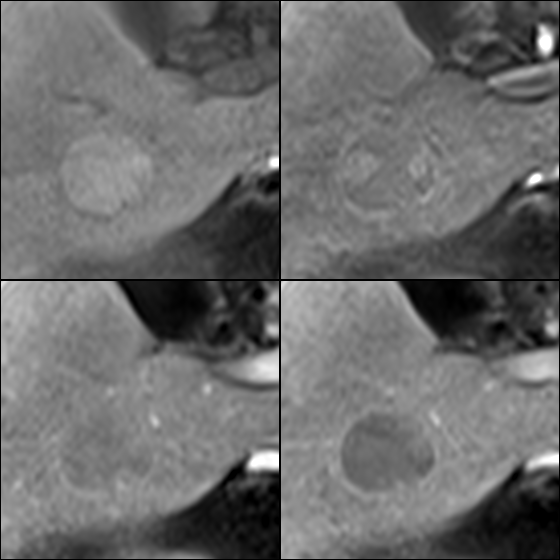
Hepatic MRI with gadolinium, four enlarged views of one part of the liver in one picture.
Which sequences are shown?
Tiles from left to right. Upper row: pre-contrast T1; arterial phase. Lower row: portal venous phase; delayed phase.
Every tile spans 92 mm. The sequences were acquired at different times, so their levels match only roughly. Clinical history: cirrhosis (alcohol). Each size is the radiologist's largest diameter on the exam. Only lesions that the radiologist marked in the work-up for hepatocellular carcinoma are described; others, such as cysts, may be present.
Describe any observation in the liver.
This image shows a mass of 34 mm in segment V. It is hyperintense on pre-contrast T1. It is about isointense to the liver in the arterial phase. It is darker than the liver in the portal venous phase (washout). It is darker than the liver in the delayed phase (washout). An enhancing capsule was recorded for this lesion. Arterial phase hyperenhancement was recorded for this lesion but is not obvious on these views.
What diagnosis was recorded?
Mass of 34 mm in segment V. Major LI-RADS features recorded: arterial phase hyperenhancement, washout and an enhancing capsule. Also recorded: nodule-in-nodule architecture and fat in the lesion. LI-RADS LR-5. Biopsy: well differentiated hepatocellular carcinoma.